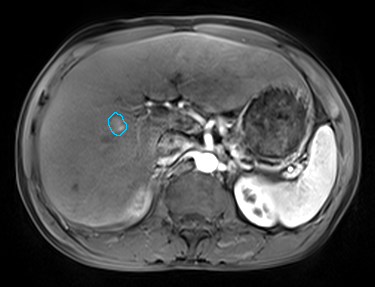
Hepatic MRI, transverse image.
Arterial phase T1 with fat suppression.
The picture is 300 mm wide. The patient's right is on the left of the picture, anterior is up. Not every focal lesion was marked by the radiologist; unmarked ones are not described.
{"findings": "There is an observation of 14 mm in segment 5. It enhances more than the liver in the arterial phase.",
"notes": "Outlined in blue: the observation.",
"impression": "With all sequences, the radiologist's category is LI-RADS LR-5. HCC by imaging criteria."}